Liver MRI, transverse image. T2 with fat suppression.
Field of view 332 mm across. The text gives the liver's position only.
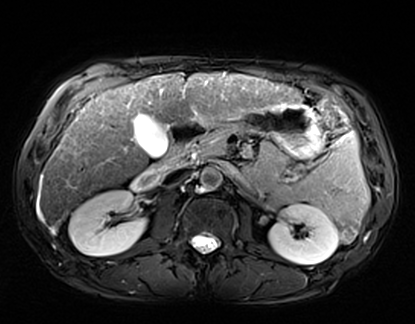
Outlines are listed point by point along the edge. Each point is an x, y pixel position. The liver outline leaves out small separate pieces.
The liver's border passes through 199,77 204,79 245,80 247,82 272,86 274,88 283,89 291,94 294,97 294,102 277,102 275,104 263,105 257,108 238,108 215,114 213,116 196,114 177,123 165,123 158,116 149,111 137,111 128,118 125,131 126,138 143,156 143,161 136,168 120,175 115,180 105,181 103,183 97,183 93,186 85,187 71,200 69,200 53,219 50,219 47,216 44,210 44,188 48,171 69,140 71,134 76,129 77,125 100,102 115,92 138,88 149,83 162,82 164,80 177,79 181,83 181,88 186,89.